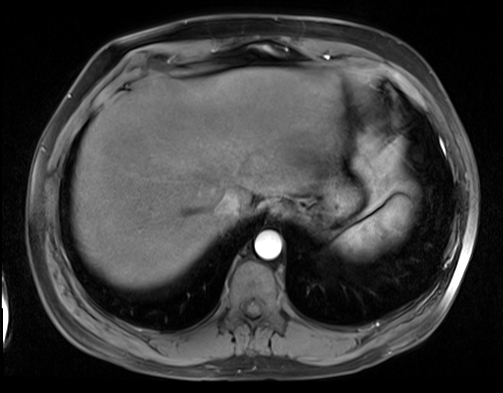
MRI abdomen, liver protocol, axial slice.
Arterial phase T1 with fat suppression.
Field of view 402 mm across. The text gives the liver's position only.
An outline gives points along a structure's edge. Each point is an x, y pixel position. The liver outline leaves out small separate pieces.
Liver outline: 250,70 323,73 335,78 338,108 326,139 307,176 294,186 268,187 263,190 255,190 244,183 233,180 225,190 219,193 209,209 216,218 222,219 222,224 225,228 208,239 184,267 166,278 146,283 129,283 119,280 97,266 87,252 83,238 82,225 80,223 78,212 78,178 80,167 87,147 90,144 93,132 105,113 124,96 137,92 138,86 140,85 160,82 204,82.